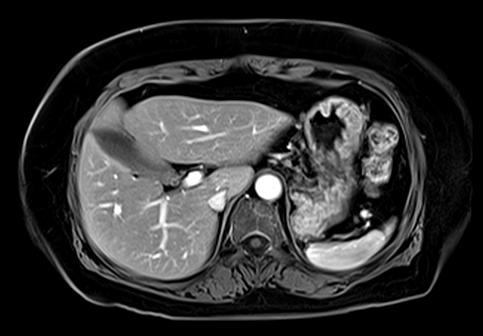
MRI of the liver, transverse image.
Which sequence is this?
Portal venous phase T1 with fat suppression.
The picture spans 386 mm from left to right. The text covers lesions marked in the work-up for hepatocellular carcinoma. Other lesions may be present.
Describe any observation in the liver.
This patient had no HCC. Chronic liver disease without cirrhosis.
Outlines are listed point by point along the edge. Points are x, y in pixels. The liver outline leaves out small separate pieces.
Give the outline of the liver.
The liver's border passes through 156,97 178,97 209,103 253,103 289,118 289,122 248,161 251,176 241,189 228,196 228,188 220,187 206,199 208,206 215,210 215,224 205,258 191,272 174,276 150,275 111,258 92,238 81,207 80,170 89,133 98,147 112,161 130,170 135,179 150,179 160,185 159,193 149,200 150,203 196,188 208,176 219,171 219,166 203,162 148,162 138,153 135,138 127,129 90,129 93,121 115,100 119,101 123,111 129,111 137,104.